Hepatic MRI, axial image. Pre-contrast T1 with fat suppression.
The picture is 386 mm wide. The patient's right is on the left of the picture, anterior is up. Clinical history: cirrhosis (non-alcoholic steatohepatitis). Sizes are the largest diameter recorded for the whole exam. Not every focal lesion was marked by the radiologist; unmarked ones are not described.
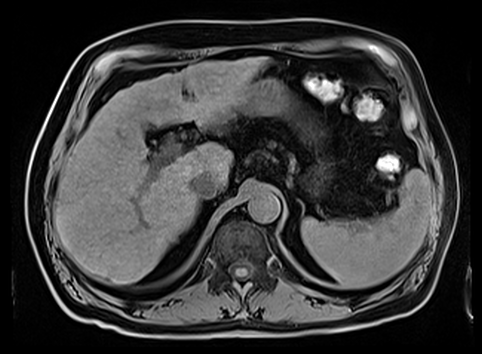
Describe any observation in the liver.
This image shows a lesion of 10 mm in segment 3. It is hypointense on pre-contrast T1.